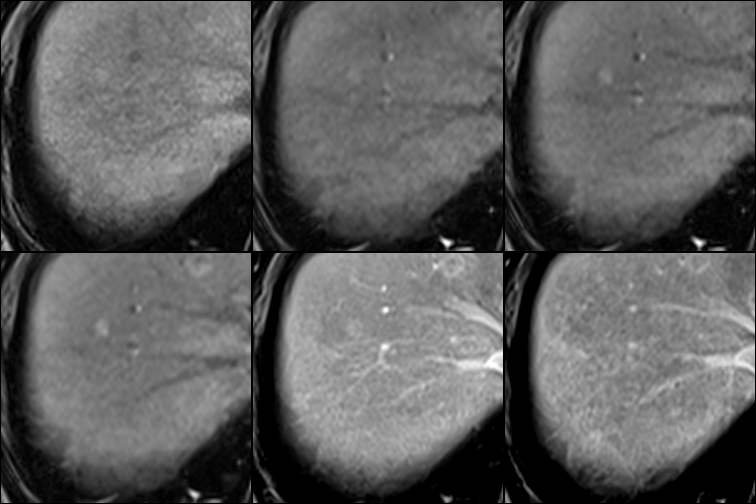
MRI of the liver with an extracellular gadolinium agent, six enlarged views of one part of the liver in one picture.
Tiles from left to right. Upper row: pre-contrast T1; first of three arterial acquisitions; arterial phase, second of three in one breath-hold. Lower row: third of three arterial acquisitions; portal venous phase; delayed phase.
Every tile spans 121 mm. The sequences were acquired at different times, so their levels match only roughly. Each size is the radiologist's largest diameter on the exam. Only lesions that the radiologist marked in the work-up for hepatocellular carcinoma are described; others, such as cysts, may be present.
Description: A lesion of 9 mm in segment 8 is seen. It is brighter than the liver on pre-contrast T1. It enhances more than the liver in the arterial phase. It does not wash out in the portal venous phase and shows no capsule. It is not visible in the delayed phase.
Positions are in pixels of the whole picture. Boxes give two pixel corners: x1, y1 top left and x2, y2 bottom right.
On the portal venous phase tile, the lesion in segment 8 lies within x1=346 y1=320 x2=362 y2=336. On the pre-contrast T1 tile, the lesion in segment 8 lies within x1=96 y1=71 x2=108 y2=82.
IMPRESSION: 9 mm lesion in segment 8. Major features: arterial phase hyperenhancement. LR-3, intermediate probability of malignancy. The radiologist's working diagnosis was a dysplastic nodule. Also in view: a lesion of 12 mm in segment 4 (LR-5, HCC by imaging).